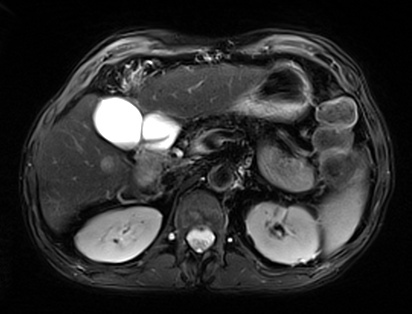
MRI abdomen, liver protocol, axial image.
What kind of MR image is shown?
Fat-suppressed T2.
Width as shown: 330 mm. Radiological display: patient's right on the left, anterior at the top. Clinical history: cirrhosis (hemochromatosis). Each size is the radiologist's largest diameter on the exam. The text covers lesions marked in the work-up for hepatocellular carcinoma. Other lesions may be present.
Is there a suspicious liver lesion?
A 15 mm segment V observation is seen. It has high signal on T2.
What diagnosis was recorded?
On the whole exam it was read as LR-4, probably HCC. Biopsy: moderately differentiated hepatocellular carcinoma.